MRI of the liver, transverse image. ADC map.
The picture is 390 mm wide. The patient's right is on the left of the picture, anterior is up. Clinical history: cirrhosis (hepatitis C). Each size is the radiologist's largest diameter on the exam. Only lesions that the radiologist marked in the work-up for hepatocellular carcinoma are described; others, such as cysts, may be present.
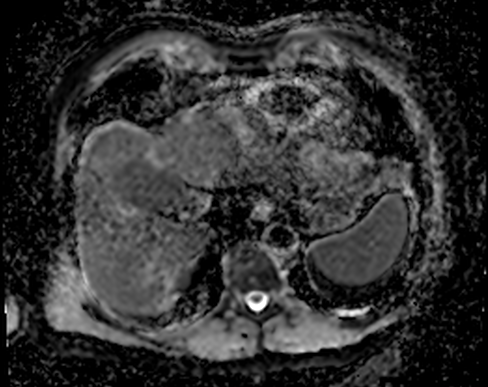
A lesion of 7.0 cm in segment 8 is seen. It is dark on the ADC map.
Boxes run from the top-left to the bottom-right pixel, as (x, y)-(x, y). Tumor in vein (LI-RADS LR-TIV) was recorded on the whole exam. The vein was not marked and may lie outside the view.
Bounding box of the lesion: (113, 160)-(181, 210). Recorded diagnosis: HCC.